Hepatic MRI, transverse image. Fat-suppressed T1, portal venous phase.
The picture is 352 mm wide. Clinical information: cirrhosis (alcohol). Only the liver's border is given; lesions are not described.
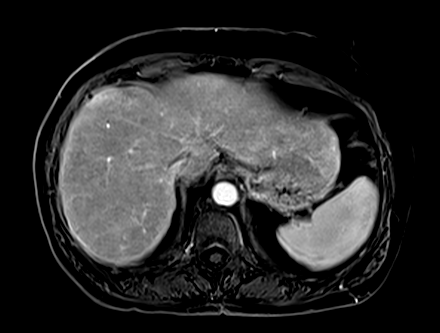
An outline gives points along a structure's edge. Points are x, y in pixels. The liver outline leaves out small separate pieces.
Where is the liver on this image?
Liver outline: (194, 75) (216, 75) (231, 78) (260, 93) (286, 114) (325, 124) (332, 131) (337, 145) (338, 163) (334, 178) (331, 184) (324, 189) (317, 187) (313, 177) (298, 166) (288, 165) (276, 160) (256, 166) (234, 157) (226, 150) (218, 149) (215, 156) (201, 171) (195, 174) (186, 174) (182, 171) (189, 157) (182, 156) (172, 160) (167, 167) (171, 172) (174, 172) (171, 181) (172, 212) (157, 242) (148, 251) (133, 260) (102, 260) (92, 254) (77, 234) (72, 231) (63, 210) (60, 168) (69, 128) (83, 106) (93, 99) (97, 92) (111, 89) (140, 89) (161, 94) (172, 84).